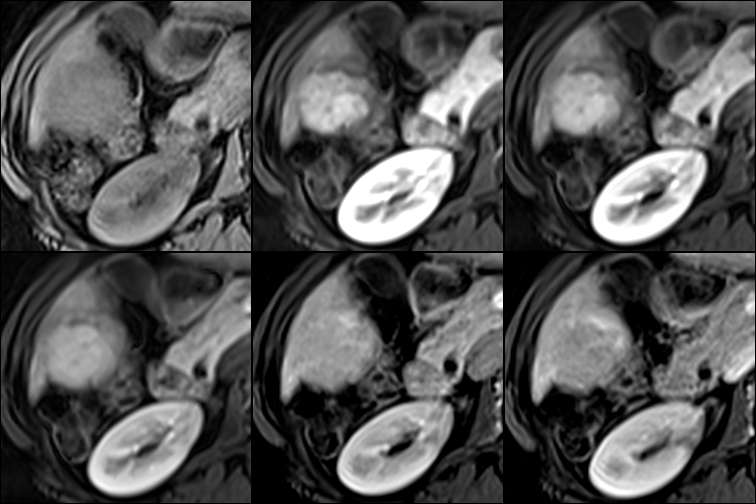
MRI of the liver with gadolinium, six enlarged views of one part of the liver in one picture.
Top row, left to right: pre-contrast T1; arterial phase, first of three in one breath-hold; second of three arterial acquisitions. Bottom row: arterial phase, third of three in one breath-hold; portal venous phase; delayed phase.
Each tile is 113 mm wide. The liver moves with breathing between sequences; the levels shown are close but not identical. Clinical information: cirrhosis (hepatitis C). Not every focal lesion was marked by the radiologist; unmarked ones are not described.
{"findings": "A 47 mm lesion in segment 5 is seen. It is hypointense on pre-contrast T1. It enhances more than the liver in the arterial phase. It is about isointense to the liver in the portal venous phase. It has nearly the same signal as the liver in the delayed phase and has an enhancing capsule. The radiologist also recorded washout, which is at most subtle on these views.",
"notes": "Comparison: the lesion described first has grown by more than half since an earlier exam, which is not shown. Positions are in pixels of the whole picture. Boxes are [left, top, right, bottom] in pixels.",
"position": "On the third arterial phase tile, the lesion lies within [45, 315, 123, 387]. Position of the lesion on the pre-contrast T1 tile: [44, 61, 125, 128].", "impression": "Lesion of 47 mm in segment 5. Further features on the exam: mosaic architecture. LR-5 (definitely HCC). Biopsy: well differentiated hepatocellular carcinoma."}